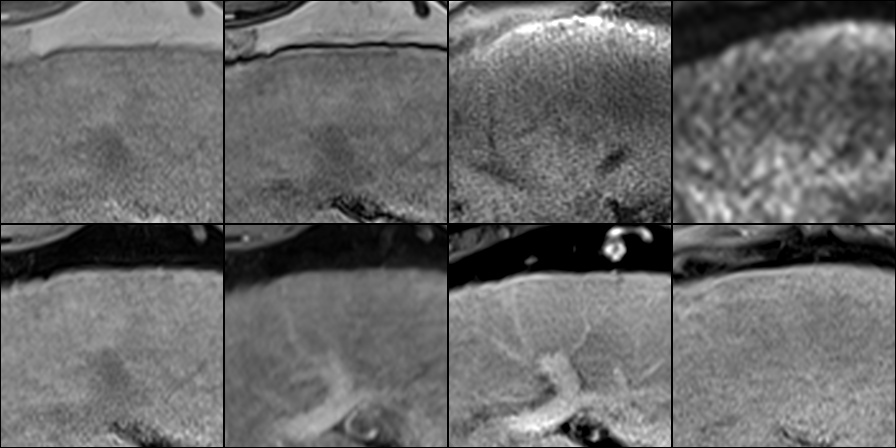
Hepatic MRI with gadolinium, eight enlarged views of one part of the liver in one picture.
Tiles from left to right. Upper row: in-phase T1; opposed-phase T1; fat-suppressed T2; high-b DWI. Lower row: pre-contrast T1; arterial phase; portal venous phase; delayed phase.
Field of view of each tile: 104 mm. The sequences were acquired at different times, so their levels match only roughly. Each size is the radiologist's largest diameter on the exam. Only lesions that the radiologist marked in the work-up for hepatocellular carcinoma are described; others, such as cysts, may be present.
IMPRESSION: No HCC was found on this exam. Background: cirrhosis.